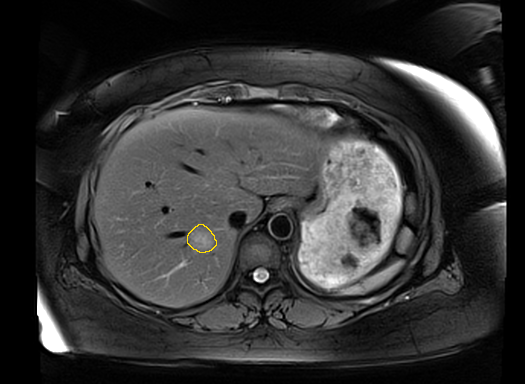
MRI of the liver, transverse image.
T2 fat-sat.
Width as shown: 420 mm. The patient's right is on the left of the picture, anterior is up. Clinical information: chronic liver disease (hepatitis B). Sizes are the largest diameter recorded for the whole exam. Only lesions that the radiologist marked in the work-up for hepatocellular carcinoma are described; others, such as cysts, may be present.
A 21 mm nodule in segment 7 is seen. It is hyperintense on T2.
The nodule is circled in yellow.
With all sequences, the radiologist's category is LR-5, definitely HCC. Biopsy showed well differentiated hepatocellular carcinoma.